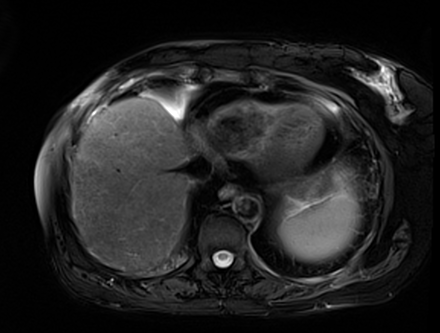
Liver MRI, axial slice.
T2 fat-sat.
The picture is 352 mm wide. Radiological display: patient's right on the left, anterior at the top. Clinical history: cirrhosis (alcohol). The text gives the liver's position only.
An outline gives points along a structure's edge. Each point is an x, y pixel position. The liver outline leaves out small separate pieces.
The outline of the liver runs through 123,102 153,102 158,104 164,115 172,122 179,132 184,135 188,147 188,156 185,159 179,164 171,165 164,170 166,173 179,174 188,182 185,216 181,230 176,242 155,263 149,266 133,266 130,264 118,264 108,261 83,234 78,223 77,165 83,151 87,132 95,119 101,113 106,110 110,110.